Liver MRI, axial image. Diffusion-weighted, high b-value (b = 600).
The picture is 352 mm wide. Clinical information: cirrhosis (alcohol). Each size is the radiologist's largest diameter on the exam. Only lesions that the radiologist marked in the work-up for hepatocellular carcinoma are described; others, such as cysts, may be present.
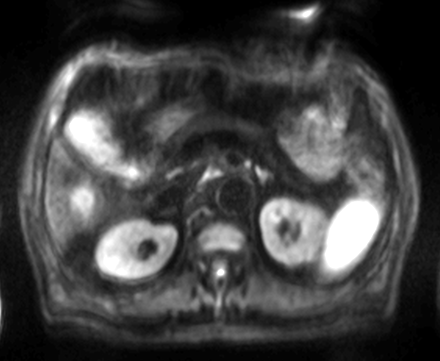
This image shows a 30 mm lesion in segment 5. It is brighter than the liver on high b-value diffusion.
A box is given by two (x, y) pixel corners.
The lesion lies within (71, 187)-(93, 222). Reading of the full exam: LI-RADS category LR-5 (definitely HCC). HCC by imaging criteria.